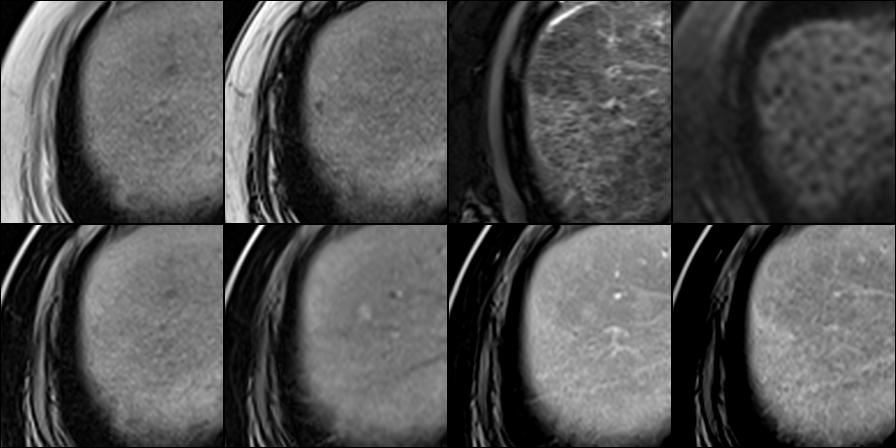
MRI of the liver with gadolinium, eight enlarged views of one part of the liver in one picture.
Top row, left to right: in-phase T1; opposed-phase T1; fat-suppressed T2; high-b DWI. Bottom row: pre-contrast T1; arterial phase; portal venous phase; delayed phase.
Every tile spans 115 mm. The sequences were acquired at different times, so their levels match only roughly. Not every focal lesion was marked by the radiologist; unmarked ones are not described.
- Findings: This image shows a 9 mm nodule in segment 8. It is slightly brighter than the liver on pre-contrast T1. It is brighter than the liver in the arterial phase. It shows no washout in the portal venous phase and has no enhancing capsule. It has no correlate on T2, on high b-value diffusion or in the delayed phase.
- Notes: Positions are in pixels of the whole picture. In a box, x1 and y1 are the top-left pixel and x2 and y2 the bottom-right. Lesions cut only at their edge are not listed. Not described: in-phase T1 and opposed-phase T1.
- Position: Position of the nodule on the pre-contrast T1 tile: x1=136 y1=307 x2=146 y2=316.
- Impression: 9 mm segment 8 nodule. LI-RADS category LR-3 (intermediate probability of malignancy). Recorded as a presumed dysplastic nodule; not diagnosed as HCC.